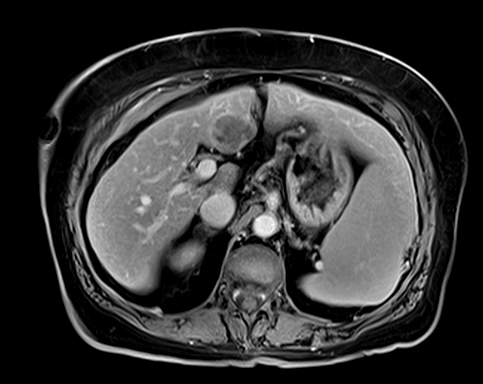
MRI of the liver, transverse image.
Delayed phase T1 with fat suppression.
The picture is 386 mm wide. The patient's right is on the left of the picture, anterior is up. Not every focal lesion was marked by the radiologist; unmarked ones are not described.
This image shows a mass of 44 mm in segment 4. It shows washout in the delayed phase. The radiologist also recorded an enhancing capsule in the delayed phase.
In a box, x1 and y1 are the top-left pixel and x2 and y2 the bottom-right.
The mass lies within x1=212 y1=114 x2=255 y2=150. On the whole exam it was read as LR-5, definitely HCC. HCC by imaging criteria.